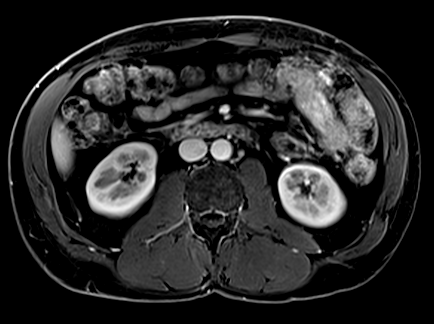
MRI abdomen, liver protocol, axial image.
T1 fat-sat after contrast, portal venous phase.
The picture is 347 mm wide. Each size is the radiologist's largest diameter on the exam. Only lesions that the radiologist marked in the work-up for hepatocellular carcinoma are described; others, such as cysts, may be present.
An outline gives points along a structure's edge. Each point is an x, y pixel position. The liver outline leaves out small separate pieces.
Liver outline: 55,131 62,134 71,155 71,162 67,169 62,169 56,159 56,153 53,145 53,135.